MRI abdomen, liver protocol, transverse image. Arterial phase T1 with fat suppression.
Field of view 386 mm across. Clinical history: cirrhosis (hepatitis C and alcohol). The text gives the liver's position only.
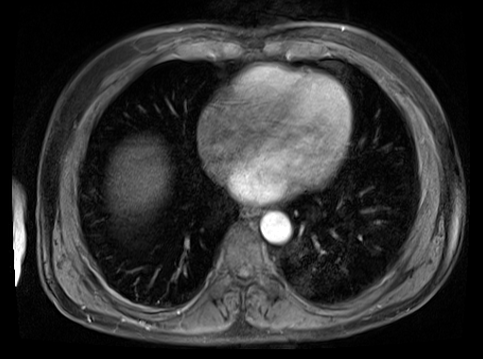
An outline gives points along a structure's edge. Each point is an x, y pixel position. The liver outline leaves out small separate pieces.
The outline of the liver runs through 143,139 151,140 156,145 161,155 165,168 164,187 158,199 153,204 144,211 130,216 119,204 115,184 115,172 122,154 133,144.